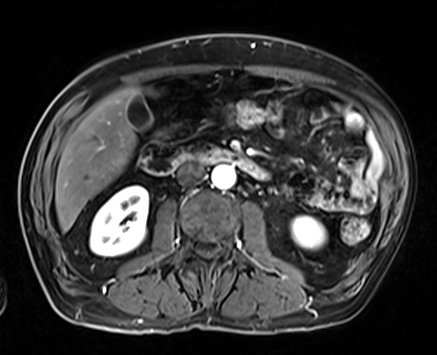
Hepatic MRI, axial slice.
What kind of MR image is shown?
T1 fat-sat after contrast, arterial phase.
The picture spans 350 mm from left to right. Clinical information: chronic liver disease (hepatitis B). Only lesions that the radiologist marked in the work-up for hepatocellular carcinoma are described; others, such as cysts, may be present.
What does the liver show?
This patient had no HCC.
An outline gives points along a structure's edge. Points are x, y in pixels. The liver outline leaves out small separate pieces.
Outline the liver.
The outline of the liver runs through (129, 89) (135, 89) (138, 93) (132, 95) (127, 100) (124, 107) (124, 118) (130, 128) (134, 143) (128, 160) (112, 178) (83, 203) (77, 214) (70, 222) (70, 225) (64, 230) (57, 204) (57, 190) (59, 174) (65, 157) (65, 152) (78, 130) (103, 104) (115, 95).